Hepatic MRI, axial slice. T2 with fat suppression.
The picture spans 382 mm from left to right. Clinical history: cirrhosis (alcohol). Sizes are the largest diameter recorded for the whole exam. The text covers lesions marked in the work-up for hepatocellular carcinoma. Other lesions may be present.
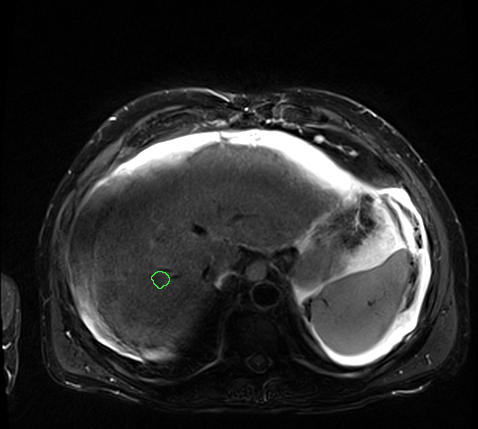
Reading: This image shows a nodule of 15 mm in segment VII. It has nearly the same signal as the liver on T2. It is cut away from its widest part here.
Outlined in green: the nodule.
Conclusion: Reading of the full exam: LR-5, definitely HCC. Biopsy: moderately differentiated hepatocellular carcinoma.